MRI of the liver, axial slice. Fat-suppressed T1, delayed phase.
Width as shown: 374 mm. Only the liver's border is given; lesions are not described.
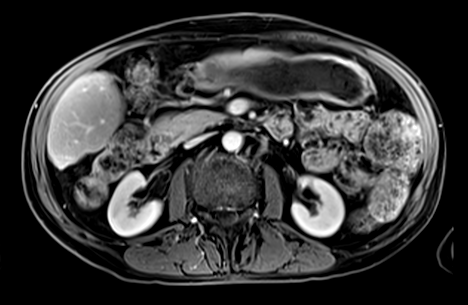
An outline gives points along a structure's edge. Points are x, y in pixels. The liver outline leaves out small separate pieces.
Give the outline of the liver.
The outline of the liver runs through 94,69 96,71 108,72 116,82 120,102 119,115 114,120 102,140 92,149 68,163 56,165 53,162 48,147 48,124 54,107 69,86 75,83 79,78 89,74.